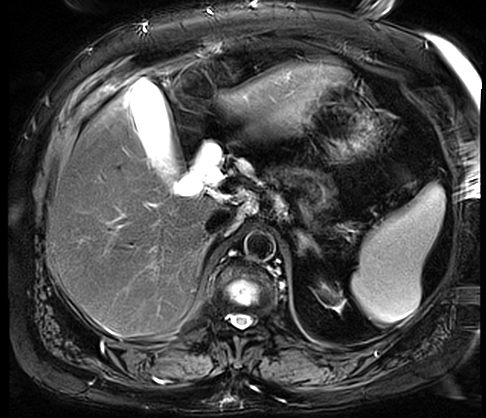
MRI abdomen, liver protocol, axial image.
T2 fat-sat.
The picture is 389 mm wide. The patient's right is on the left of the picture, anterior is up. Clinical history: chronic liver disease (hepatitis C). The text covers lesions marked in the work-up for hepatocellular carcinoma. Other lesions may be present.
No HCC was found on this exam.
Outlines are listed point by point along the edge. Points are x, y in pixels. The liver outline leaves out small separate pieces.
The liver's border passes through 119,101 124,101 129,109 133,131 135,133 141,155 152,170 156,179 168,191 172,192 177,197 185,200 209,200 213,204 210,208 210,215 204,224 202,237 197,242 194,249 187,296 181,310 170,321 164,322 161,325 147,330 136,330 133,332 116,330 97,318 69,287 58,272 51,257 52,208 55,202 57,186 72,158 78,142 86,131 96,121 101,113 103,113 112,104. Another part of it: 291,63 330,63 339,66 347,74 347,77 343,82 327,86 321,92 299,125 293,129 284,130 273,124 264,123 261,120 252,118 249,115 228,111 216,99 219,96 229,95 248,87.